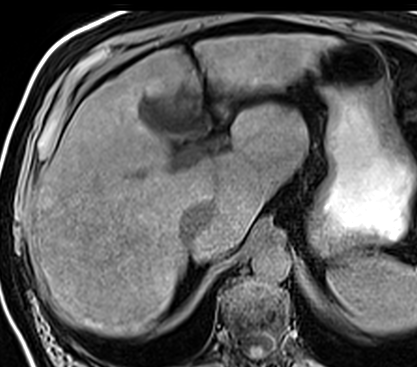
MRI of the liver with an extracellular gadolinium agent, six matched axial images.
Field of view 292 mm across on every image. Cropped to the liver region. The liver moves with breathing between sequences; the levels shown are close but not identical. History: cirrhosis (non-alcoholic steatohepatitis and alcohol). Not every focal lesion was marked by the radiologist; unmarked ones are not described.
1. Unenhanced T1 fat-sat. The 12 mm segment VII lesion is not visible on pre-contrast T1.
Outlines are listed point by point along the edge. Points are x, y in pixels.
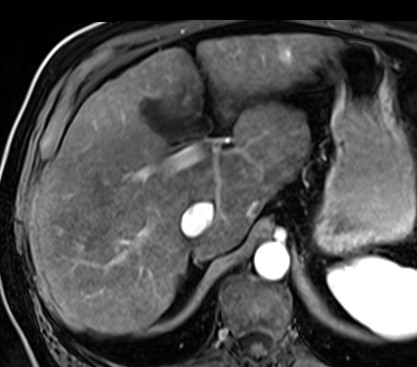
2. Fat-suppressed T1, arterial phase. The lesion in segment VII enhances more than the liver in the arterial phase. Outline of the lesion in segment VII: 76,243 80,243 84,246 84,251 75,249 74,245.
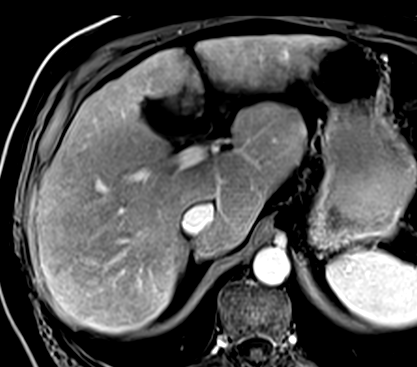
3. Fat-suppressed T1, portal venous phase. The lesion in segment VII has no correlate in the portal venous phase.
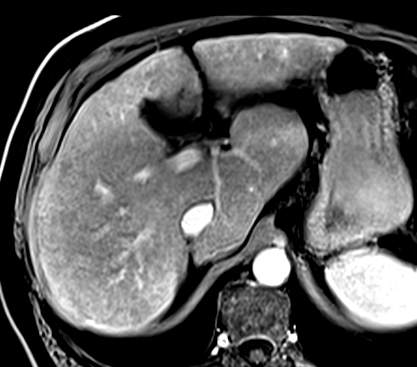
4. T1 fat-sat after contrast, delayed phase. The lesion in segment VII has no correlate in the delayed phase.
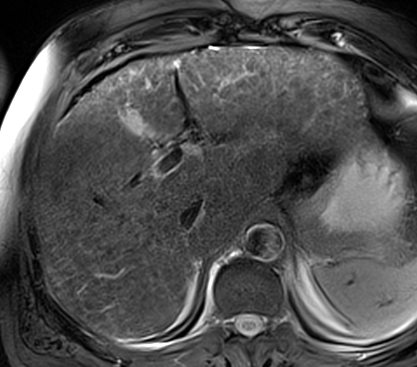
5. T2 with fat suppression. The lesion in segment VII is not visible on T2.
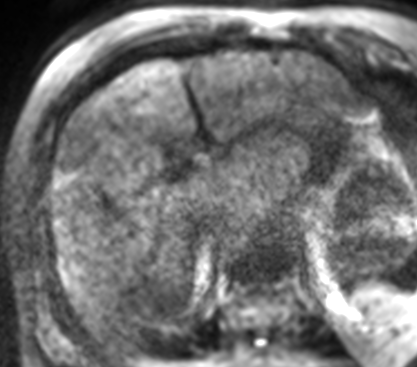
6. Diffusion-weighted, high b-value, b800. The lesion in segment VII is not visible on high b-value diffusion.
Description: It is small, is seen only after contrast and enhances in the arterial phase without washout, which fits nodule-like arterial phase hyperenhancement (NAPH).
Impression: 12 mm segment VII lesion. LI-RADS category LR-3 (intermediate probability of malignancy). The radiologist's working diagnosis was a dysplastic nodule. Another marked finding is a 12 mm segment III lesion (LR-5, HCC by imaging).